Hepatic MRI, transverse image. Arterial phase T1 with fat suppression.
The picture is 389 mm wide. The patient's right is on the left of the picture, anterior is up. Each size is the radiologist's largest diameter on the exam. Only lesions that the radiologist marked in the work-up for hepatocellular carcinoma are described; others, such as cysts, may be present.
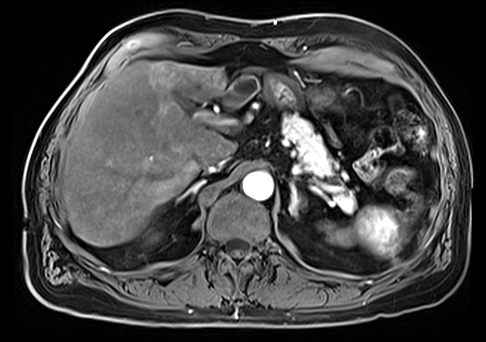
No HCC was found on this exam. The liver is cirrhotic.